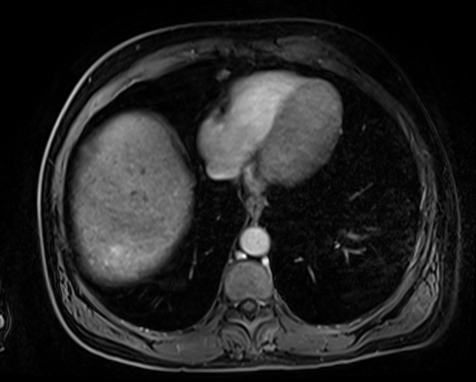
Liver MRI, axial slice.
Arterial phase T1 with fat suppression.
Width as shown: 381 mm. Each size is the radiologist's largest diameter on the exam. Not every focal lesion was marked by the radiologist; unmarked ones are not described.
{"findings": "There is a nodule of 13 mm in segment 7. It enhances more than the liver in the arterial phase. This slice passes off its center.",
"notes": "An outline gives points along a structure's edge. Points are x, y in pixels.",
"position": "Outline of the nodule: 115,245 121,247 119,254 115,254 112,250.", "impression": "On the whole exam it was read as LR-2 (probably benign). Final label: hemangioma."}